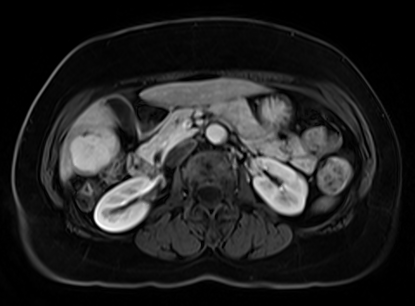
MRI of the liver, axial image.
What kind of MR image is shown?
Arterial phase T1 with fat suppression.
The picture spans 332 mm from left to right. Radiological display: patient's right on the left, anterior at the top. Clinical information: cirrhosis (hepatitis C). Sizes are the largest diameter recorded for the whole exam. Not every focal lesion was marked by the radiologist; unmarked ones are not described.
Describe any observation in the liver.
Mass of 47 mm in segment V. It is hyperenhancing in the arterial phase.
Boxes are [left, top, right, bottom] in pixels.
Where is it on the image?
Position of the mass: [69, 126, 119, 174].